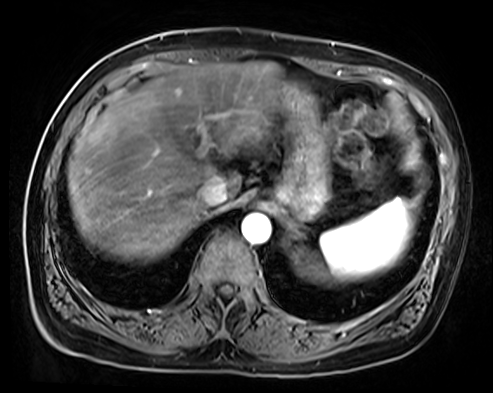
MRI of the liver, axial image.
Arterial phase T1 with fat suppression.
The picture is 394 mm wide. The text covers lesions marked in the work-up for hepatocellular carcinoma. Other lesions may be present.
This image shows a 35 mm mass in segment 8. It shows arterial phase hyperenhancement. It is cut away from its widest part here. There is a nodule of 9 mm in segment 4. It shows arterial phase hyperenhancement.
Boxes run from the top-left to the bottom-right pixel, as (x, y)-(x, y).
The mass in segment 8 lies within (89, 116)-(116, 146). The nodule in segment 4 lies within (175, 88)-(181, 97).